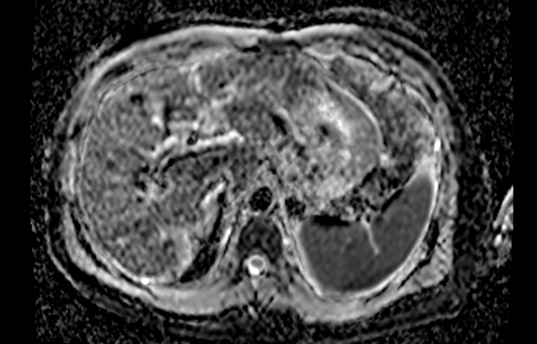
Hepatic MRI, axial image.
ADC map.
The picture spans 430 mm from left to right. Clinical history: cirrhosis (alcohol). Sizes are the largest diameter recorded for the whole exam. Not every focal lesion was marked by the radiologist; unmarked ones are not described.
{"findings": "There is a 34 mm segment 5 observation. It is visible on the ADC map.", "impression": "With all sequences, the radiologist's category is LI-RADS category LR-5 (definitely HCC). Biopsy showed well differentiated hepatocellular carcinoma."}